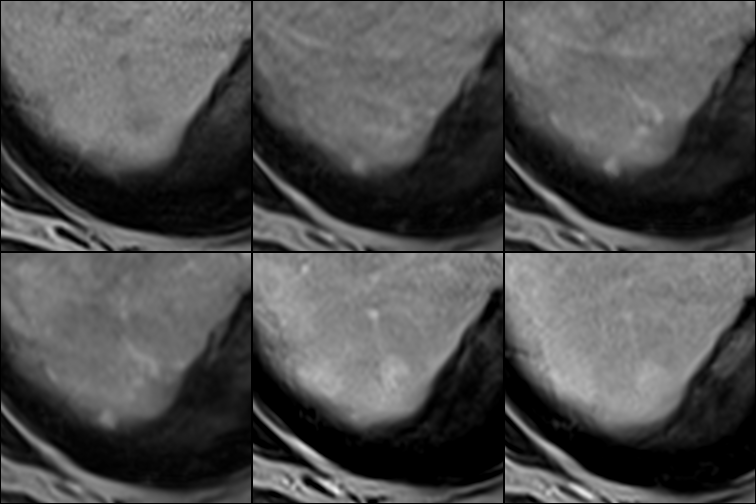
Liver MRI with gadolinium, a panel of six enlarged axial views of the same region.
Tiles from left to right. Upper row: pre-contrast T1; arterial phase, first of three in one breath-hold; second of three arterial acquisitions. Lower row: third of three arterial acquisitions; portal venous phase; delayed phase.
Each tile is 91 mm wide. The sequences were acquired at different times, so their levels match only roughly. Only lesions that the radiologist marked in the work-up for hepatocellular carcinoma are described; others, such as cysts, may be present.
- Findings: This image shows a 15 mm segment 7 nodule. It is darker than the liver on pre-contrast T1. It is brighter than the liver in the arterial phase. It remains hyperintense to the liver in the portal venous phase without washout and has no enhancing capsule. It stays brighter than the liver in the delayed phase (no washout).
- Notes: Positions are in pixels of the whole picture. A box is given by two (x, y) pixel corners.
- Position: On the third arterial phase tile, the nodule lies within (127, 358)-(160, 391).
- Impression: Nodule of 15 mm in segment 7. LI-RADS LR-2. Final label: hemangioma.